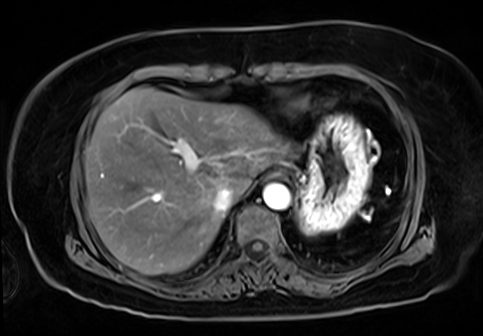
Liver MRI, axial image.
Fat-suppressed T1, arterial phase.
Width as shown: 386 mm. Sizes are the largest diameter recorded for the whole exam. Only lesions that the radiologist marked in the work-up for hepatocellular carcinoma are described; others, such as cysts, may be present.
- Impression: This patient had no HCC. Chronic liver disease without cirrhosis.
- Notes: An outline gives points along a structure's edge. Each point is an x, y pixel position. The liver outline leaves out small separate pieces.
The liver's border passes through 138,89 149,89 157,92 164,92 179,99 203,105 235,107 252,112 269,127 278,138 292,145 290,157 288,159 267,164 261,169 254,171 248,188 237,200 232,199 232,193 229,189 221,188 216,194 215,206 216,209 222,213 222,216 214,234 203,251 195,260 185,267 159,274 151,274 133,269 122,262 112,251 102,236 88,193 88,153 99,123 110,107 120,98.